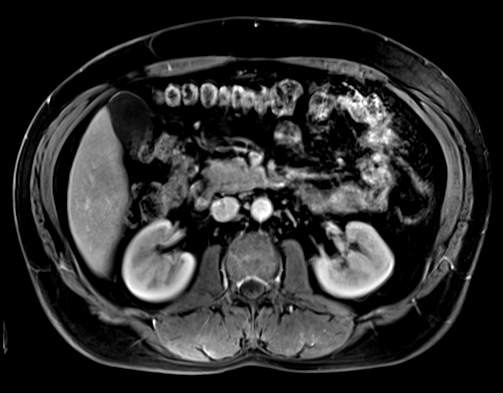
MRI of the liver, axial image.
Portal venous phase T1 with fat suppression.
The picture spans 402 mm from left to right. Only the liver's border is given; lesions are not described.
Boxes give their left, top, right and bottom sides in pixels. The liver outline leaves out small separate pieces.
Bounding box of the liver: left=71, top=110, right=124, bottom=271.